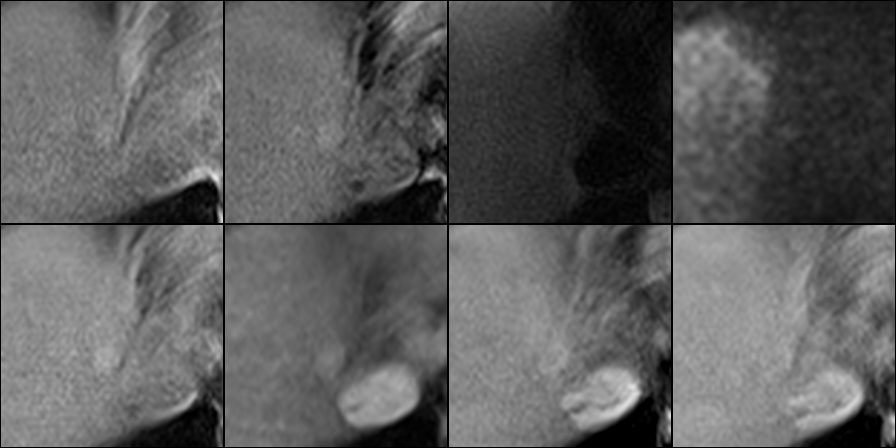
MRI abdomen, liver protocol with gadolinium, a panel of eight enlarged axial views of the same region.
Tiles from left to right. Upper row: in-phase T1; opposed-phase T1; fat-suppressed T2; high-b DWI. Lower row: pre-contrast T1; arterial phase; portal venous phase; delayed phase.
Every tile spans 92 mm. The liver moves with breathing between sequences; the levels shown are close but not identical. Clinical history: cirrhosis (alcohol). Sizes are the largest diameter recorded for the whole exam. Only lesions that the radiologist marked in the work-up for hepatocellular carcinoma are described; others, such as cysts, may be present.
A 16 mm lesion in segment 8 is seen. It has high signal on pre-contrast T1. It is hyperintense in the arterial phase. It has nearly the same signal as the liver in the portal venous phase. It is about isointense to the liver in the delayed phase. It has no correlate on T2. An enhancing capsule was recorded for this lesion. Washout was recorded for this lesion and is subtle at most on these views.
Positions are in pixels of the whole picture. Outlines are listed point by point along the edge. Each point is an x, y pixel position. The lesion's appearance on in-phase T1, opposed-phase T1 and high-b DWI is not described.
On the pre-contrast T1 tile, the outline of the lesion runs through 109,347 118,353 119,359 109,372 100,372 94,366 94,354. Outline of the lesion on the portal venous phase tile: 553,346 566,349 567,361 560,371 543,371 542,361. Major LI-RADS features recorded: arterial phase hyperenhancement, washout and an enhancing capsule. LR-5 (definitely HCC). Diagnosed as hepatocellular carcinoma on imaging.